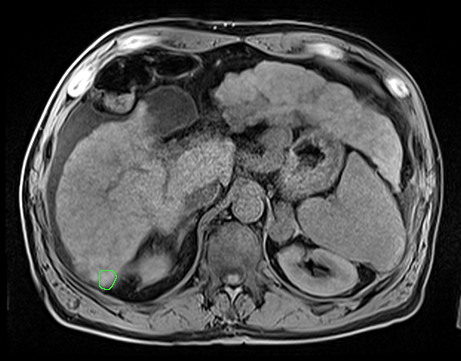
Liver MRI, axial slice.
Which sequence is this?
Fat-suppressed T1 before contrast.
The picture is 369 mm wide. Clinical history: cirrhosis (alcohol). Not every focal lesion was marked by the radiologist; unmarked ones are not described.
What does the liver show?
A lesion of 1.6 cm in segment VII is seen. It is slightly brighter than the liver on pre-contrast T1.
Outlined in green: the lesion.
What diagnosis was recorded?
With all sequences, the radiologist's category is LI-RADS LR-3. The radiologist's working diagnosis was a dysplastic nodule.